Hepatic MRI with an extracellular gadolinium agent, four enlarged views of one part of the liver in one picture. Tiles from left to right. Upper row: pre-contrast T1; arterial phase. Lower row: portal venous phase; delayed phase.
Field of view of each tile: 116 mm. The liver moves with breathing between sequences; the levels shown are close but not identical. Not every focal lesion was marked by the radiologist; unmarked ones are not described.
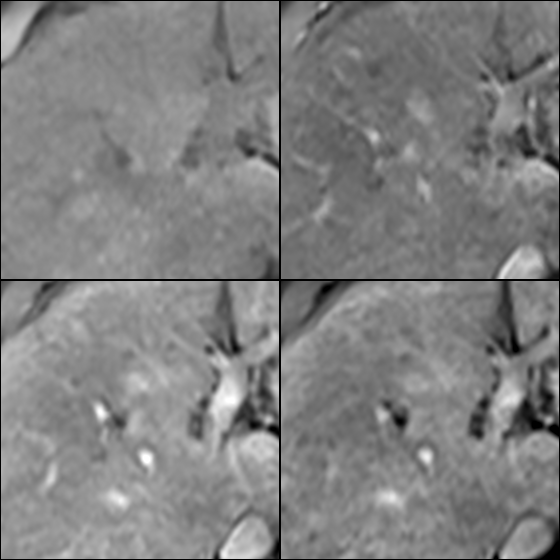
This image shows an observation of 15 mm in segment 4. It is hyperenhancing in the arterial phase. It remains hyperintense to the liver in the portal venous phase without washout and shows no capsule. It is brighter than the liver in the delayed phase. It is not visible on pre-contrast T1. Washout in the delayed phase was recorded for this lesion but is not obvious on these views. These views pass off its widest part. Major LI-RADS features recorded: arterial phase hyperenhancement and washout. LR-4 (probably HCC). The major features alone would give LR-5; the radiologist chose one step lower. Recorded as a presumed dysplastic nodule; not diagnosed as HCC. Another marked finding is a 14 mm segment 5 observation (LR-5, HCC by imaging).